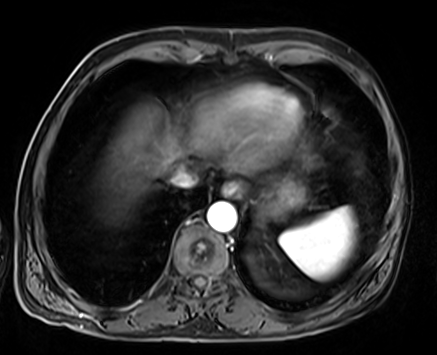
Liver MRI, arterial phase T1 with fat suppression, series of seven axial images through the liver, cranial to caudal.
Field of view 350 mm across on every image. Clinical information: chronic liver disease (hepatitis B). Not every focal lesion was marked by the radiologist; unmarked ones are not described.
1.
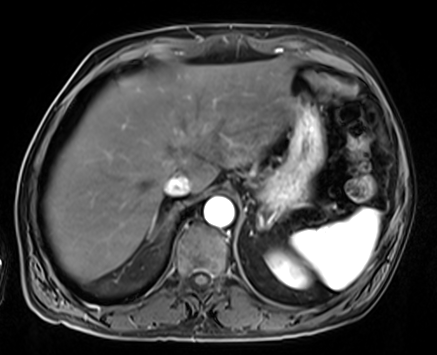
2.
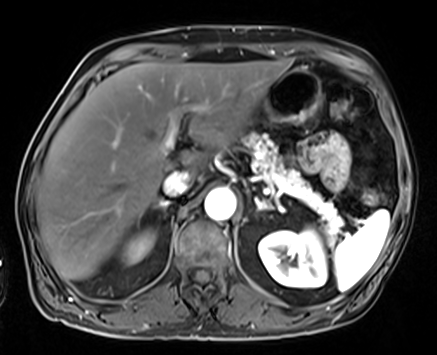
3.
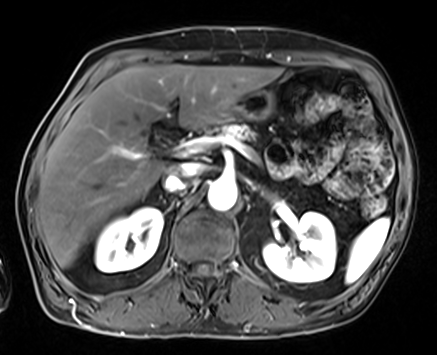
4.
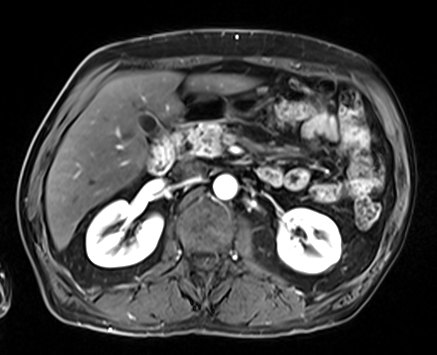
5.
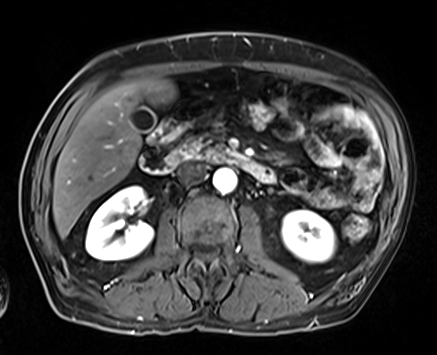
6.
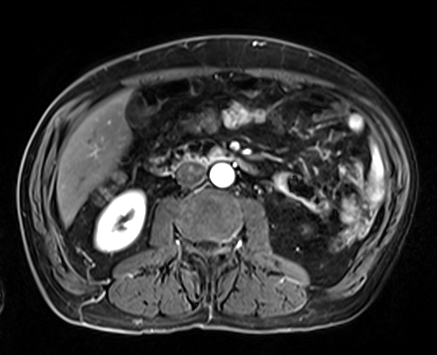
7.
No hepatocellular carcinoma was diagnosed in this patient.